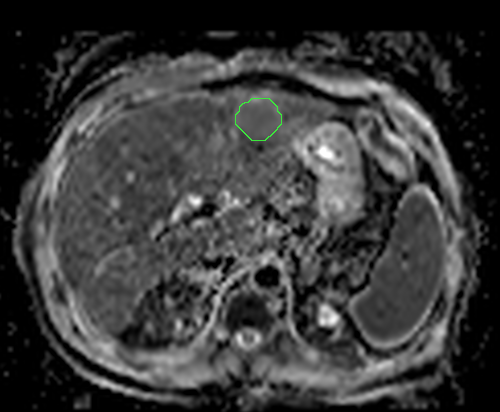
MRI of the liver, axial slice.
Apparent diffusion coefficient map.
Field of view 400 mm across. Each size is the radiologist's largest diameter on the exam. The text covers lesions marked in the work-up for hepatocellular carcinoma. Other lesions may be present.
Findings: This image shows an observation of 4.2 cm in segment III. It is visible on the ADC map.
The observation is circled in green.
Conclusion: On the whole exam it was read as LI-RADS LR-5. Diagnosed as hepatocellular carcinoma on imaging.